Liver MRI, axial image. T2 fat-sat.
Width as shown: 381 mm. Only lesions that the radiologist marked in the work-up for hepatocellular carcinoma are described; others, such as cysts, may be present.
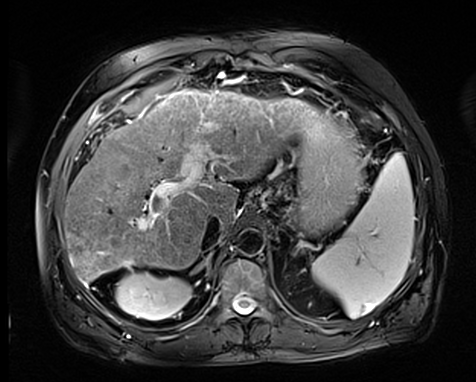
Findings: 28 mm lesion in segment 8. It is about isointense to the liver on T2.
Impression: On the whole exam it was read as LR-5 (definitely HCC). HCC by imaging criteria.